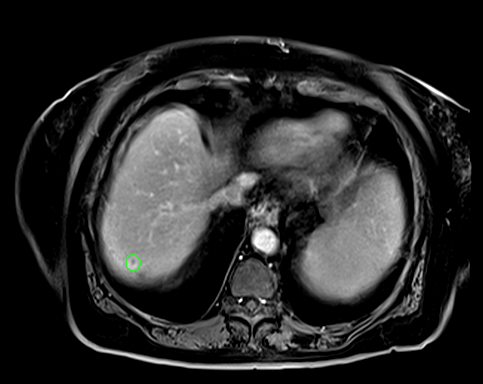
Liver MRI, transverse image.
T1 fat-sat after contrast, portal venous phase.
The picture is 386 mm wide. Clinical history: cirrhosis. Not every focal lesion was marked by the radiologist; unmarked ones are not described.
This image shows a 1.2 cm lesion in segment 7. It does not wash out in the portal venous phase and is bordered by an enhancing capsule.
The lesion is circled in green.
On the whole exam it was read as LR-4, probably HCC. Recorded as a presumed dysplastic nodule; not diagnosed as HCC.